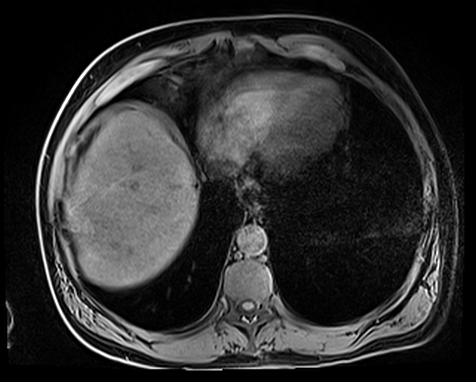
MRI abdomen, liver protocol, axial image.
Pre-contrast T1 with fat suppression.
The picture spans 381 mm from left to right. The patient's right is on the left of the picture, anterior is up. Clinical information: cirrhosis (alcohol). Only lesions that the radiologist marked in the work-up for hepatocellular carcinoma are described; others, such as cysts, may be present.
Description: There is a 13 mm observation in segment VII. It is hypointense on pre-contrast T1.
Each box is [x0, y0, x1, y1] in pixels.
The observation lies within [110, 241, 120, 249].
Conclusion: Reading of the full exam: LR-2 (probably benign). Final label: hemangioma.